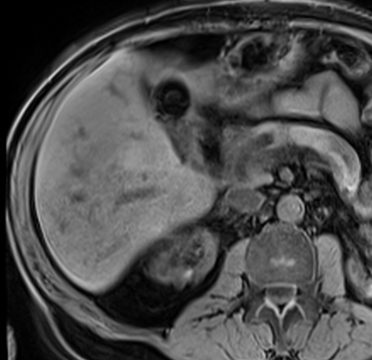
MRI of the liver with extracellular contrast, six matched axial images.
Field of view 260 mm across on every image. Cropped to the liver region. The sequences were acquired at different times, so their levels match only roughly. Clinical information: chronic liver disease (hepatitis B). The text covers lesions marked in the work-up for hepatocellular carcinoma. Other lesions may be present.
Image 1 of 6: Fat-suppressed T1 before contrast.
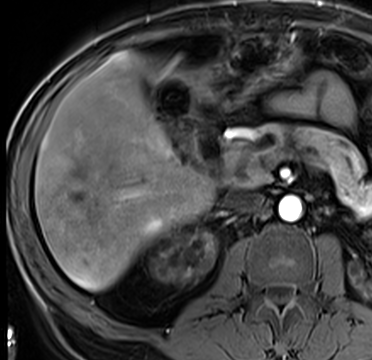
Image 2 of 6: T1 fat-sat after contrast, arterial phase.
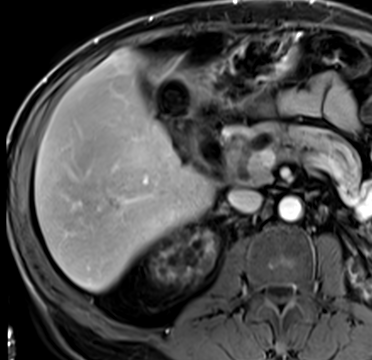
Image 3 of 6: T1 fat-sat after contrast, portal venous phase.
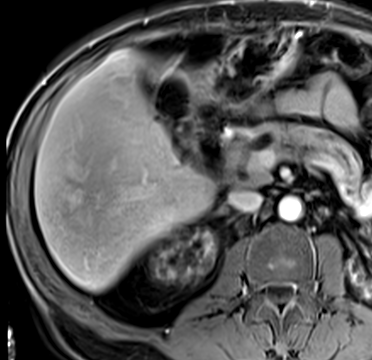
Image 4 of 6: T1 fat-sat after contrast, delayed phase.
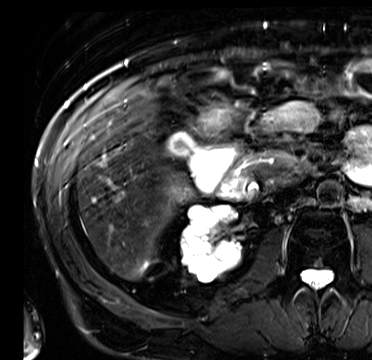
Image 5 of 6: Fat-suppressed T2.
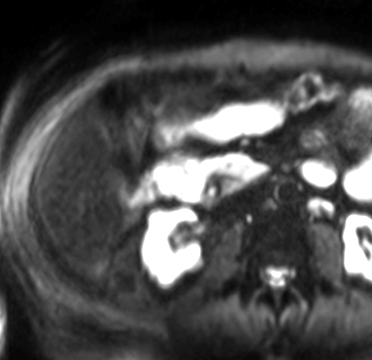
Image 6 of 6: Diffusion-weighted, high b-value, b600.
IMPRESSION: This patient had no HCC.